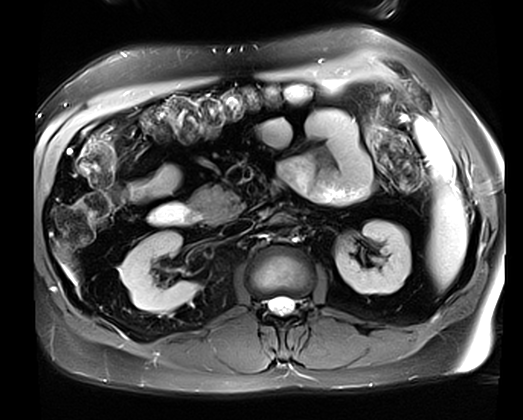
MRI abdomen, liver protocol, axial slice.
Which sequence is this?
T2 with fat suppression.
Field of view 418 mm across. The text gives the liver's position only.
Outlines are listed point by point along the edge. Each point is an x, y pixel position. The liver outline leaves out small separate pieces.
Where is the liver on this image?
The liver's border passes through 58,244 60,244 74,258 77,271 58,253.